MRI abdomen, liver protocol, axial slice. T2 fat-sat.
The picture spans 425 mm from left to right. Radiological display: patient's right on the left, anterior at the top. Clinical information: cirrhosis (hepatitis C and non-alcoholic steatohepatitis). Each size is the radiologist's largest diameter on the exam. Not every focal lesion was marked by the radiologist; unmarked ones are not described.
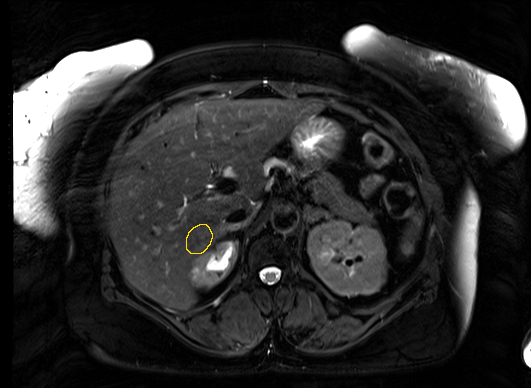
A 30 mm observation in segment 7 is seen. It has nearly the same signal as the liver on T2.
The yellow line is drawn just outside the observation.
With all sequences, the radiologist's category is LI-RADS category LR-5 (definitely HCC). Tissue diagnosis: well differentiated HCC.